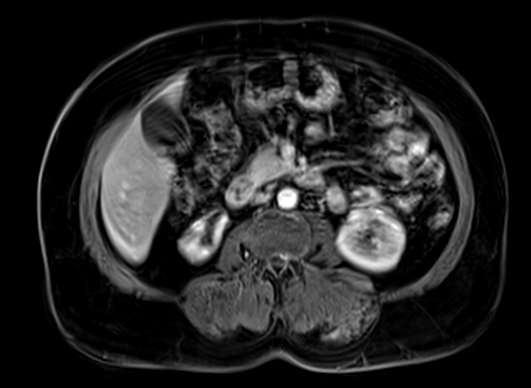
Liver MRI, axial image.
Fat-suppressed T1, portal venous phase.
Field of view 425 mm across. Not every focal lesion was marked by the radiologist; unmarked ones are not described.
Findings: There is a nodule of 18 mm in segment 5. It remains hyperintense to the liver in the portal venous phase without washout and has no enhancing capsule. It is cut away from its widest part here.